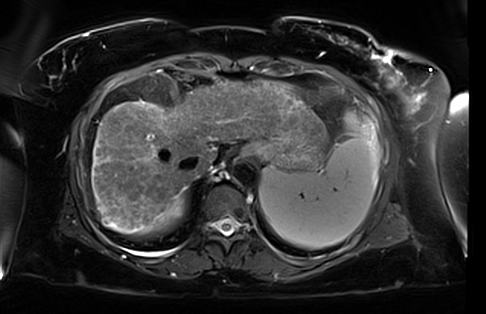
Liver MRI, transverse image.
T2 with fat suppression.
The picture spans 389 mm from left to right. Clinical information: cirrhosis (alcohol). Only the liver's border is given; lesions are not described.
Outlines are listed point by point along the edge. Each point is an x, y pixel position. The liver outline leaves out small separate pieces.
Liver outline: (215, 85) (261, 87) (267, 90) (275, 90) (279, 93) (300, 100) (313, 112) (325, 139) (325, 146) (294, 134) (275, 134) (273, 136) (262, 137) (239, 136) (232, 137) (230, 139) (206, 139) (203, 142) (204, 146) (209, 151) (214, 152) (212, 157) (194, 177) (178, 186) (177, 189) (149, 217) (137, 226) (126, 227) (120, 224) (100, 201) (94, 184) (94, 156) (96, 154) (97, 137) (106, 116) (125, 103) (147, 103) (161, 109) (171, 109) (195, 91) (201, 88) (213, 87).